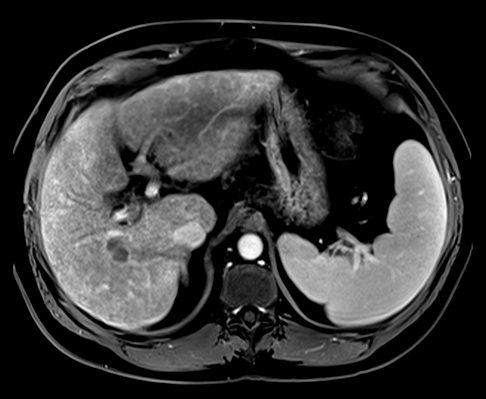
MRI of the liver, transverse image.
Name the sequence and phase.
T1 fat-sat after contrast, delayed phase.
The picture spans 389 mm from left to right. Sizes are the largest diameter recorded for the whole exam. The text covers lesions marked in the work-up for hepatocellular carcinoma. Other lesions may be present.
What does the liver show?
A 29 mm lesion in segment VII is seen. It shows washout in the delayed phase and is bordered by an enhancing capsule.
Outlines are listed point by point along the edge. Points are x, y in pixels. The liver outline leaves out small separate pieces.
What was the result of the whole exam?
On the whole exam it was read as LR-5, definitely HCC. Diagnosed as hepatocellular carcinoma on imaging.
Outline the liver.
The liver's border passes through 220,68 275,70 282,74 282,80 281,83 273,89 272,93 264,103 260,111 257,128 242,150 220,171 208,179 192,185 201,194 211,199 217,208 217,211 215,213 214,223 199,239 193,258 193,264 187,273 177,300 171,310 162,318 157,321 134,325 132,327 119,324 94,313 80,300 78,300 60,279 43,244 40,226 38,224 38,199 40,197 40,182 43,170 63,137 92,105 109,99 111,104 116,108 121,101 129,98 140,90 145,89 148,85 160,80 183,73 194,73 200,70 218,70.